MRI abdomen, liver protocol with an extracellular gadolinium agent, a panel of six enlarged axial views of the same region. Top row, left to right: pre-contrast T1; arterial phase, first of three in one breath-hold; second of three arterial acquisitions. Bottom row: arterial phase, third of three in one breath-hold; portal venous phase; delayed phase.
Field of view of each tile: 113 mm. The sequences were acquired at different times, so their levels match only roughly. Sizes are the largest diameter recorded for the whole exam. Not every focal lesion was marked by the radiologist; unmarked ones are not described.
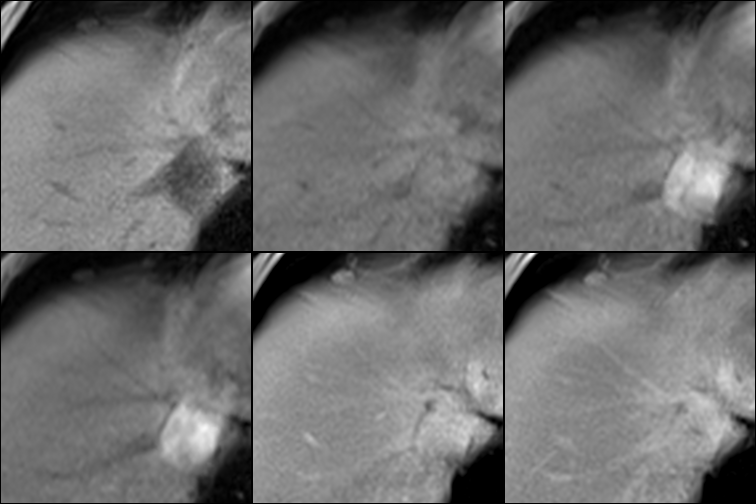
Impression: This patient had no HCC. Chronic liver disease without cirrhosis.